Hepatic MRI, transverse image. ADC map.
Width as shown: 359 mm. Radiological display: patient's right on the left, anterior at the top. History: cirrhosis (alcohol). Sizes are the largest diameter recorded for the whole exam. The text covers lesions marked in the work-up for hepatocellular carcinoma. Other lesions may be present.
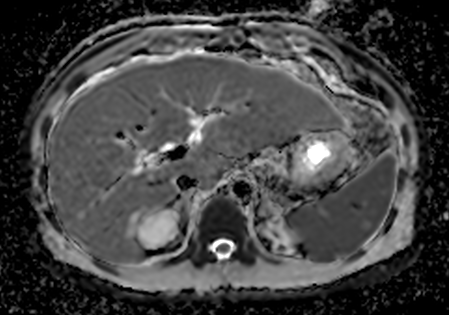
No HCC was found on this exam.